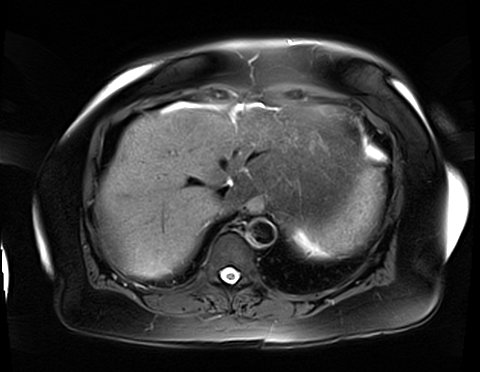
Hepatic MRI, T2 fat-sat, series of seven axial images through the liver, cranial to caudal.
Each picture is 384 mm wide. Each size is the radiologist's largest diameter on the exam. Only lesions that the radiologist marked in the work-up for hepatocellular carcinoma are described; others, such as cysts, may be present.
Image 1 of 7
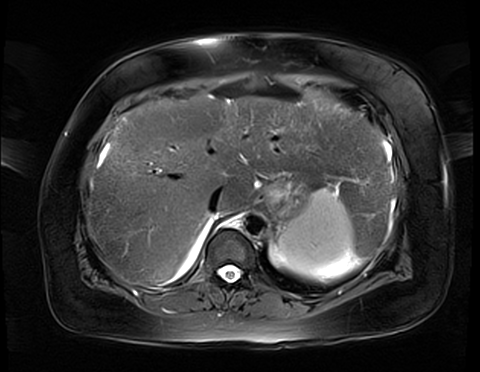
Image 2 of 7
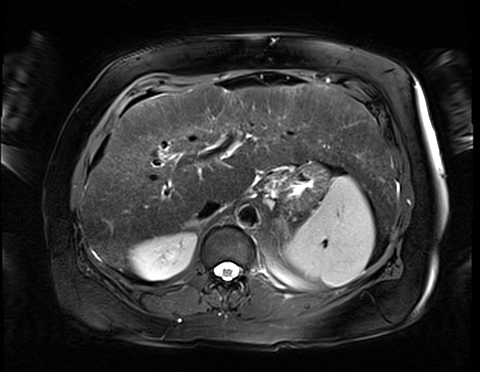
Image 3 of 7
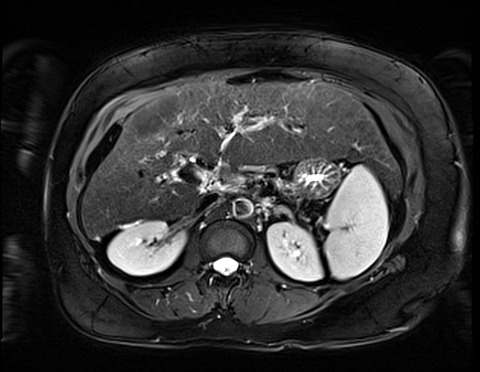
Image 4 of 7
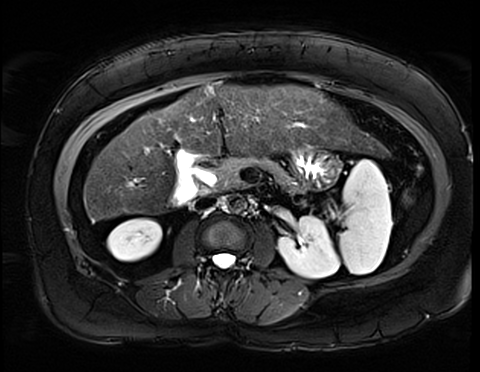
Image 5 of 7
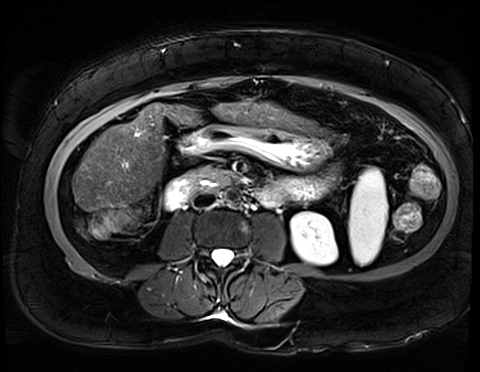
Image 6 of 7
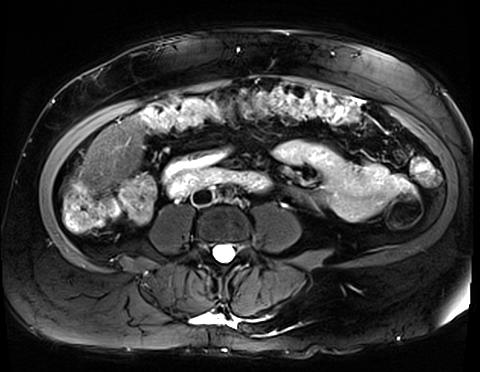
Image 7 of 7
- Impression: No HCC was found on this exam. The liver is cirrhotic.